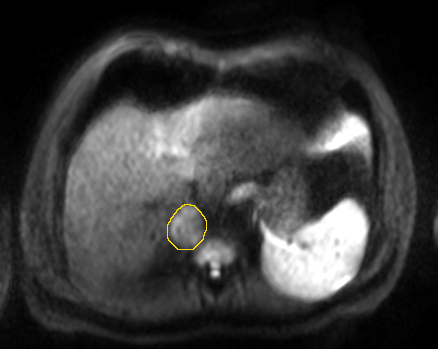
MRI abdomen, liver protocol, axial slice.
DWI at high b-value, b600.
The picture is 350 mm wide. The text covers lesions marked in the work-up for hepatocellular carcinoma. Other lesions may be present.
There is a 32 mm segment VII lesion. It is hyperintense on high b-value diffusion.
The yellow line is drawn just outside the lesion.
On the whole exam it was read as LR-5, definitely HCC. Tissue diagnosis: moderately differentiated HCC.